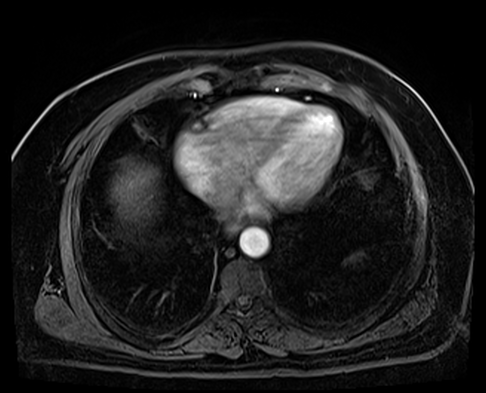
MRI of the liver, transverse image.
Fat-suppressed T1, arterial phase.
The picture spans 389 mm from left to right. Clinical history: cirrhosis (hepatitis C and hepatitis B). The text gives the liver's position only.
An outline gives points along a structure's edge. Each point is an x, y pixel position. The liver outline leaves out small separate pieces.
Liver outline: 133,166 147,166 154,169 154,174 150,178 144,193 144,211 136,217 125,213 115,202 115,198 117,196 117,185 121,178.